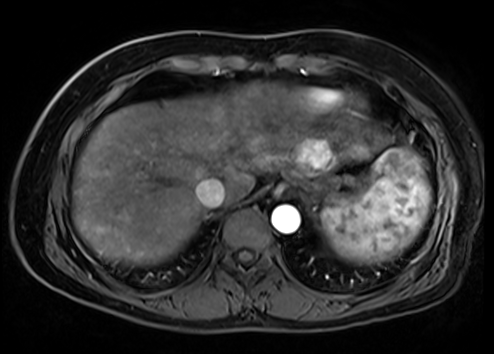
MRI of the liver, axial slice.
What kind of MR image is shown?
T1 fat-sat after contrast, arterial phase.
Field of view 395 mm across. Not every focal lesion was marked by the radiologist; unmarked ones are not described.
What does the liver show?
A 37 mm lesion in segment 2 is seen. It shows arterial phase hyperenhancement.